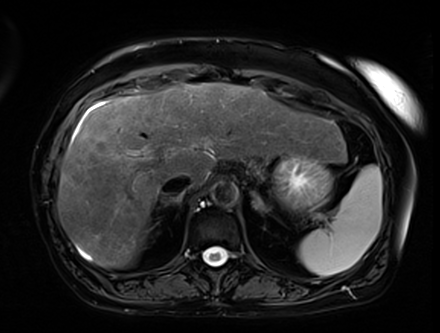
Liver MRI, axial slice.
Fat-suppressed T2.
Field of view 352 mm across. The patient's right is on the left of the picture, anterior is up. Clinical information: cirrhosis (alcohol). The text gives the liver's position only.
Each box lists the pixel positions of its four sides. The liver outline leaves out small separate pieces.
Bounding box of the liver: left=60, top=84, right=345, bottom=266.